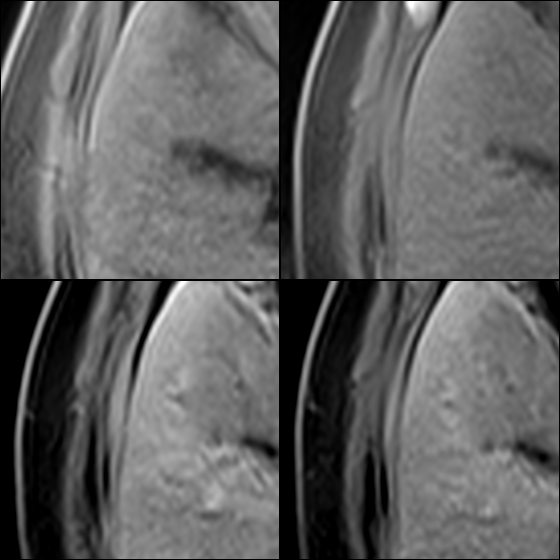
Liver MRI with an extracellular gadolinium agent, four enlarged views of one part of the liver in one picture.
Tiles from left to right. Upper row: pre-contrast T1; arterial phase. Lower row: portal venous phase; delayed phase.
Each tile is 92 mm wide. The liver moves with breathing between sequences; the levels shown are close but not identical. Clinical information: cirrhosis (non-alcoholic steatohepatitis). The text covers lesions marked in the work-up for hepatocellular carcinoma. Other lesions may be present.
- Impression: This patient had no HCC.